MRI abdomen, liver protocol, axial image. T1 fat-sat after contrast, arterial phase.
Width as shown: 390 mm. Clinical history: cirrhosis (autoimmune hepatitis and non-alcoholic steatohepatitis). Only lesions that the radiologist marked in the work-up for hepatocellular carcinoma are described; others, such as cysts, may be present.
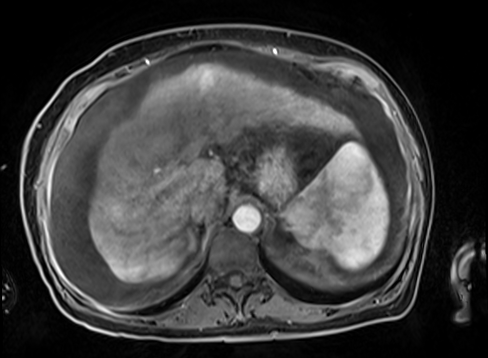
Reading: There is a 15 mm segment 6 lesion. It shows arterial phase hyperenhancement. This slice passes off its center. There is a lesion of 18 mm in segment 3. It enhances more than the liver in the arterial phase.
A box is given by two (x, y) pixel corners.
Bounding box of the lesion in segment 6: (113, 205)-(121, 215). Bounding box of the lesion in segment 3: (201, 73)-(212, 87).
Impression: Whole exam. The lesion in segment 6: LR-5, HCC by imaging. The lesion in segment 3: LR-5, HCC by imaging.